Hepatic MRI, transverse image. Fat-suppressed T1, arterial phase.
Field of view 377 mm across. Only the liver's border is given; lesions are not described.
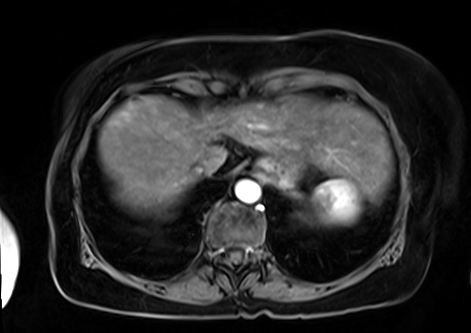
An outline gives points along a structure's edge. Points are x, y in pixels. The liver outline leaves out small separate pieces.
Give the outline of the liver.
Liver outline: (145, 96) (161, 96) (175, 99) (198, 119) (205, 119) (228, 108) (258, 102) (338, 104) (362, 109) (373, 117) (382, 128) (387, 138) (391, 154) (390, 184) (384, 197) (379, 203) (373, 201) (370, 196) (365, 193) (357, 178) (349, 175) (334, 174) (301, 155) (276, 153) (250, 146) (230, 134) (221, 131) (200, 150) (195, 159) (196, 163) (193, 165) (193, 173) (197, 177) (201, 178) (187, 190) (184, 198) (174, 212) (164, 219) (145, 219) (130, 215) (122, 210) (113, 197) (109, 182) (109, 173) (100, 154) (100, 143) (105, 125) (112, 112) (125, 103) (132, 102).